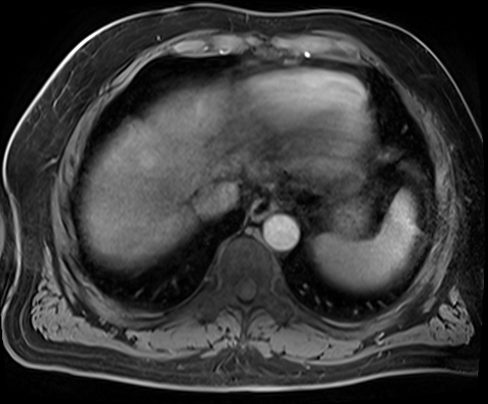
MRI of the liver, axial image.
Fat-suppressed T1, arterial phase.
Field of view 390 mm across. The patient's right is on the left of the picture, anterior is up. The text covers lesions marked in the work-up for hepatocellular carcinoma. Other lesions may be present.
An observation of 15 mm in segment VIII is seen. It enhances more than the liver in the arterial phase.
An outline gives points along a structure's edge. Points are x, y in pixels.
Outline of the observation: 144,153 150,154 155,160 152,166 146,167 143,165 141,156.